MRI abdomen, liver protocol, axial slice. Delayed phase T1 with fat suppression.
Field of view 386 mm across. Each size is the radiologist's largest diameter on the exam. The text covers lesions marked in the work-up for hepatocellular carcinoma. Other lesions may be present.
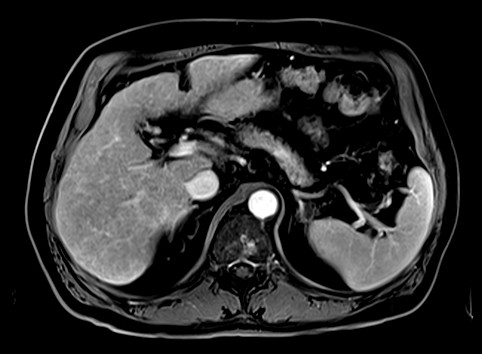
Nodule of 1.0 cm in segment 3. It is darker than the liver in the delayed phase (washout). The radiologist also recorded an enhancing capsule in the delayed phase.
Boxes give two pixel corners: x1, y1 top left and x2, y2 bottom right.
Position of the nodule: x1=197 y1=84 x2=202 y2=92.